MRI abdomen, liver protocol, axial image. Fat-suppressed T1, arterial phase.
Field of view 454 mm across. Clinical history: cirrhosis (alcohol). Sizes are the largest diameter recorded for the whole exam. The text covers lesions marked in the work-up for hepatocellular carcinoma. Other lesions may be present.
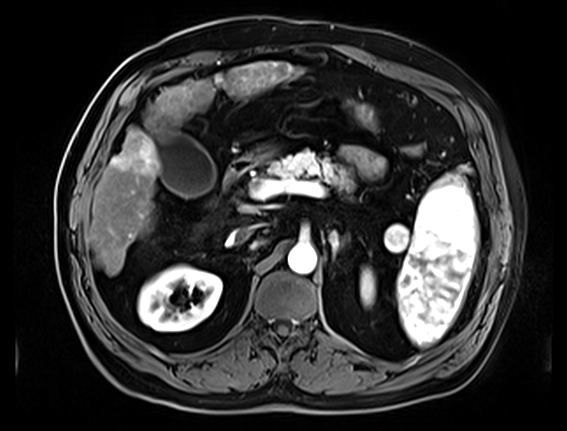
- Findings: A 4.8 cm segment 5 mass is seen. It shows arterial phase hyperenhancement.
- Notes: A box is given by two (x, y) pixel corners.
- Position: Position of the mass: (110, 140)-(159, 176).
- Impression: With all sequences, the radiologist's category is LI-RADS category LR-5 (definitely HCC). Biopsy: well differentiated hepatocellular carcinoma.